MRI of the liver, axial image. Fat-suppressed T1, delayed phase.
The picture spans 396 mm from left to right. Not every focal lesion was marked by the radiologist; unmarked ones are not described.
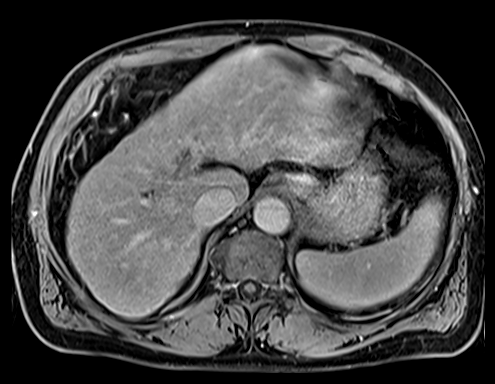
21 mm lesion in segment VI. It is about isointense to the liver in the delayed phase. The radiologist also recorded an enhancing capsule in the delayed phase. Washout in the delayed phase was recorded for this lesion and is subtle at most on this image.
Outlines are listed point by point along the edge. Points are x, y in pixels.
The outline of the lesion runs through 173,188 175,188 183,197 183,206 175,213 168,211 164,206 164,195. On the whole exam it was read as LI-RADS LR-5. Biopsy: well differentiated hepatocellular carcinoma.